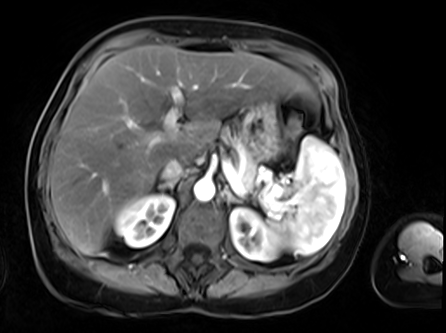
Hepatic MRI, axial slice.
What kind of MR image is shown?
Arterial phase T1 with fat suppression.
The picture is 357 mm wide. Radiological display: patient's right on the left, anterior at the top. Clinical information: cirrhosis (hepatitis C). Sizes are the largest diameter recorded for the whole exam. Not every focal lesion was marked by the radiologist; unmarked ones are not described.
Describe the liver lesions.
There is an observation of 12 mm in segment 8. It shows peripheral arterial enhancement. This slice passes off its center.
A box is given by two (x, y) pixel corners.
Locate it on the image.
Bounding box of the observation: (98, 128)-(107, 137).